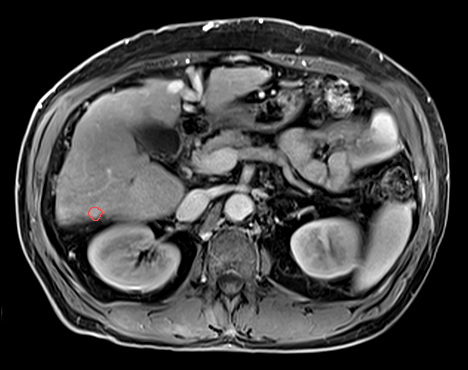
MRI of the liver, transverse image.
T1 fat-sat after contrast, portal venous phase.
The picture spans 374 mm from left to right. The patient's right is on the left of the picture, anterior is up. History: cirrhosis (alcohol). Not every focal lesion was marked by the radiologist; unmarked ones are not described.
- Findings: A 10 mm nodule in segment 6 is seen. It remains hyperintense to the liver in the portal venous phase without washout and has no enhancing capsule.
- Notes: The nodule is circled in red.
- Impression: With all sequences, the radiologist's category is LI-RADS category LR-2 (probably benign). Recorded as a hemangioma.